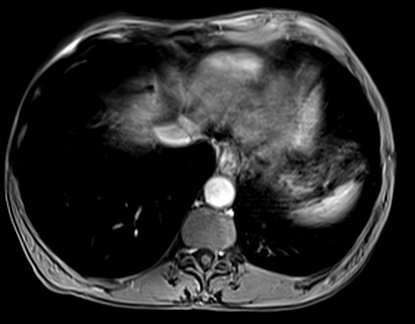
MRI of the liver, axial image.
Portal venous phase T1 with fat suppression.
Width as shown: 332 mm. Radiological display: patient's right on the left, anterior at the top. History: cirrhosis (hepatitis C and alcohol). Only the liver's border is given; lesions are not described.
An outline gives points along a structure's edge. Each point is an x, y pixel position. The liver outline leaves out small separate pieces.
The outline of the liver runs through 181,78 202,78 204,80 218,81 228,86 258,91 266,90 271,83 282,78 287,86 288,95 291,99 290,119 288,125 257,141 242,141 221,120 207,114 168,114 155,120 150,125 149,142 138,142 121,136 123,132 123,109 130,102 142,96 148,96 156,93 172,81 179,80.